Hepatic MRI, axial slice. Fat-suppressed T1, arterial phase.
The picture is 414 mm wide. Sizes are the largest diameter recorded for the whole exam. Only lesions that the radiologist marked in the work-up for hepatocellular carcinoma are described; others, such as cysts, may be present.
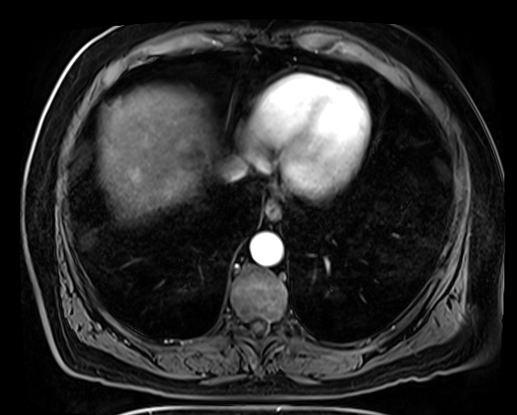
Lesion of 1.9 cm in segment 8. It enhances more than the liver in the arterial phase. This slice passes off its center.
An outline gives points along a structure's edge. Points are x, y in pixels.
Outline of the lesion: 135,169 138,169 139,171 139,177 136,181 132,179 132,173. On the whole exam it was read as LR-4, probably HCC. The radiologist's working diagnosis was a dysplastic nodule.